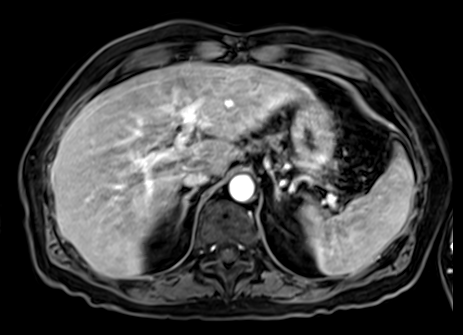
Liver MRI, axial slice.
Fat-suppressed T1, portal venous phase.
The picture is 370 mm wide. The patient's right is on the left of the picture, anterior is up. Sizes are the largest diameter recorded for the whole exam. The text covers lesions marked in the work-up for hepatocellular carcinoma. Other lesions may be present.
Description: This image shows a lesion in segments 2 and 4. It washes out in the portal venous phase. It is cut away from its widest part here. The radiologist also recorded an enhancing capsule in the portal venous phase.
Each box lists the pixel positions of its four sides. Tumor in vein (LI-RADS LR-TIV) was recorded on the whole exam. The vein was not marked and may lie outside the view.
Position of the lesion: left=188, top=118, right=219, bottom=151.
Conclusion: Tissue diagnosis: well differentiated HCC.